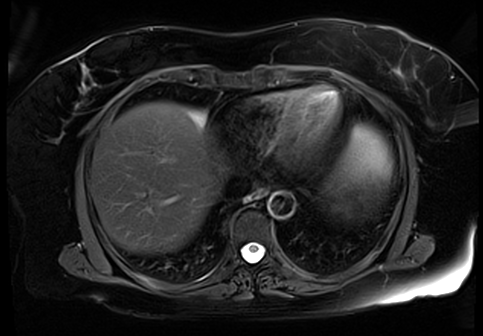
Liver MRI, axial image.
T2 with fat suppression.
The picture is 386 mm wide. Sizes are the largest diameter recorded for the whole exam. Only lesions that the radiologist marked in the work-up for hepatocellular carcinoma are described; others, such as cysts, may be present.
IMPRESSION: No HCC was found on this exam. Chronic liver disease without cirrhosis.